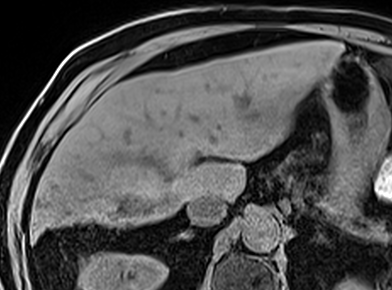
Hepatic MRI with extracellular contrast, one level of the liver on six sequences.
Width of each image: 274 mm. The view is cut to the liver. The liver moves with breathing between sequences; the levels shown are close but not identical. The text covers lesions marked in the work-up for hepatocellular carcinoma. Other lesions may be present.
1. Pre-contrast T1 with fat suppression.
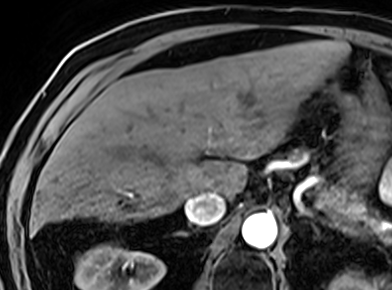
2. First of three arterial acquisitions.
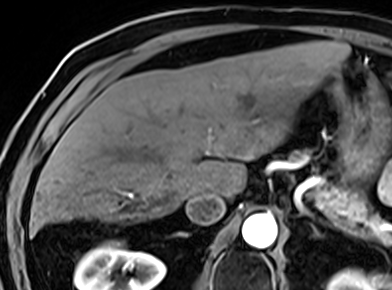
3. Arterial phase, second of three in one breath-hold.
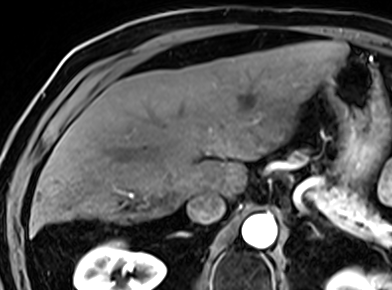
4. Third of three arterial acquisitions.
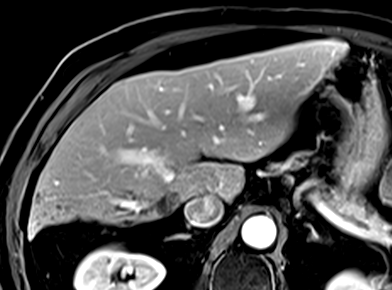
5. T1 fat-sat after contrast, portal venous phase.
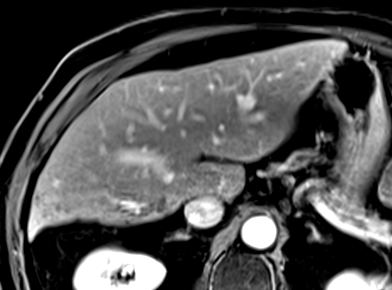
6. T1 fat-sat after contrast, delayed phase.
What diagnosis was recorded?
No hepatocellular carcinoma was diagnosed in this patient. Background: cirrhosis.